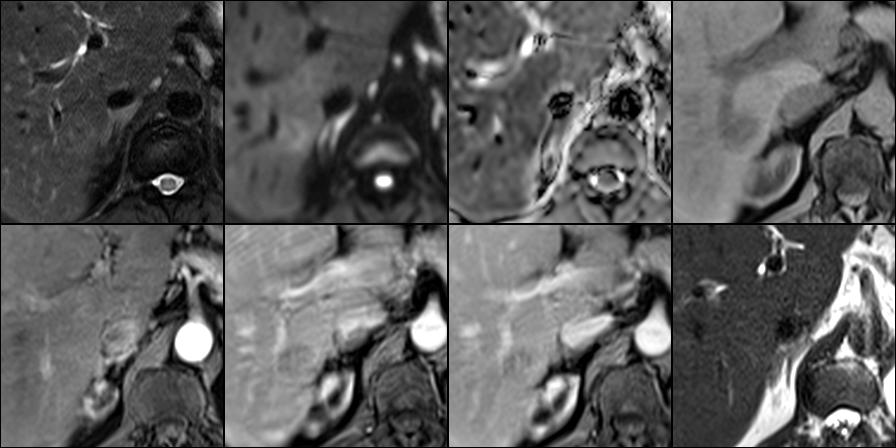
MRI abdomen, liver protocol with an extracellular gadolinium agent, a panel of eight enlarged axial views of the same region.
Tiles from left to right. Upper row: fat-suppressed T2; high-b DWI; ADC map; pre-contrast T1. Lower row: arterial phase; portal venous phase; delayed phase; T2 HASTE.
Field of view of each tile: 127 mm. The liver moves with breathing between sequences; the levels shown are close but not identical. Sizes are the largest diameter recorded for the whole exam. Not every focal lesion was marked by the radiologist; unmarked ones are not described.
{"findings": "There is a 3.0 cm lesion in segment 7. It is mildly hyperintense on T2. It is mildly hyperintense on high b-value diffusion. It is darker than the liver on pre-contrast T1. It shows faint arterial phase hyperenhancement. It washes out in the portal venous phase. It shows washout in the delayed phase. It is not visible on the ADC map. These views pass off its widest part.",
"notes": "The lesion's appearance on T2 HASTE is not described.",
"impression": "3.0 cm segment 7 lesion. Further features on the exam: fat in the lesion. LR-5 (definitely HCC). Biopsy: well differentiated hepatocellular carcinoma."}